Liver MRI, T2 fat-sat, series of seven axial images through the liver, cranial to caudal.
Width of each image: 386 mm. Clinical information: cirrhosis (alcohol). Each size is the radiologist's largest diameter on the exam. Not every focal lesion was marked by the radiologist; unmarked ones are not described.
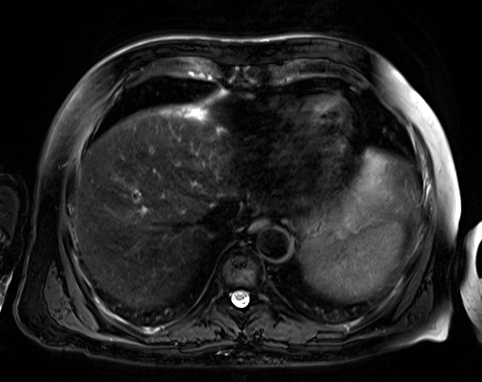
(1/7)
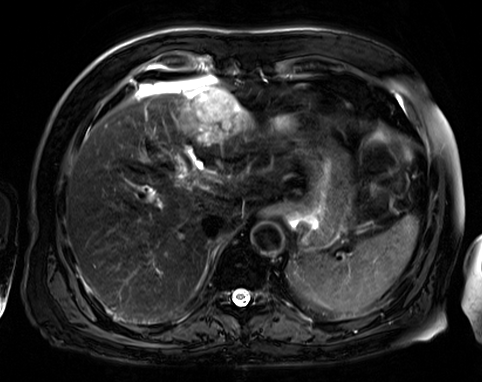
(2/7) An observation of 62 mm in segments 2 and 3 is brighter than the liver on T2.
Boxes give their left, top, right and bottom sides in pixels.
Position of the observation: left=181, top=89, right=247, bottom=143.
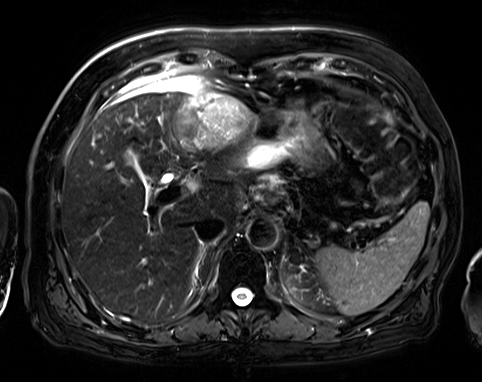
(3/7) The observation is seen again. Bounding box of the observation: left=174, top=95, right=250, bottom=152.
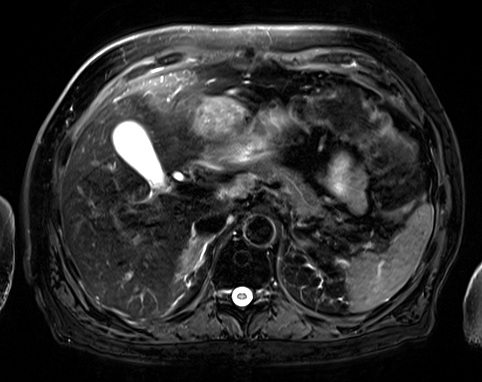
(4/7) The observation is seen again. Position of the observation: left=195, top=98, right=243, bottom=139.
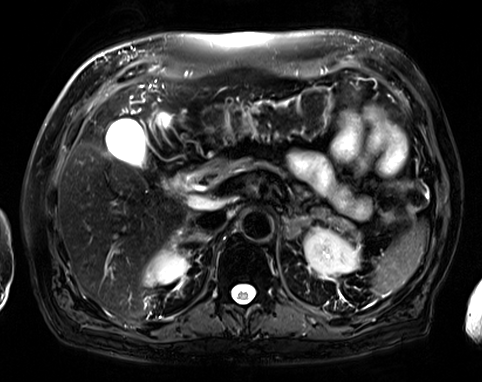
(5/7)
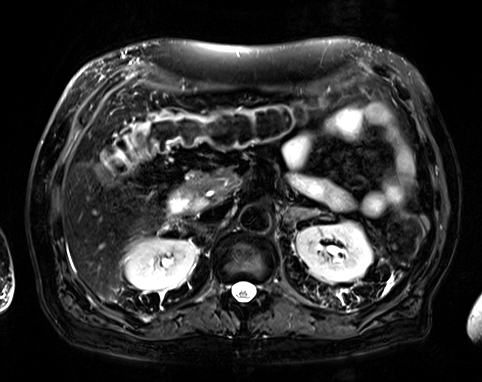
(6/7)
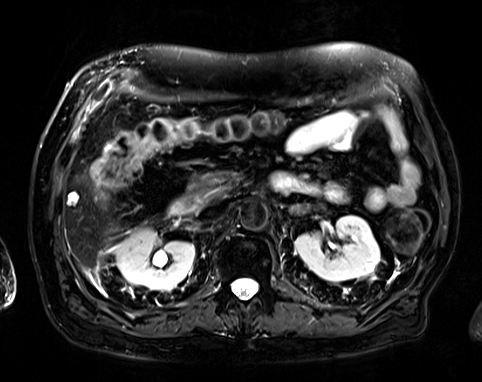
(7/7)
{"impression": "One lesion marked on this exam: 62 mm observation in segments 2 and 3, LR-5, HCC by imaging. Single tumor, early stage by the Barcelona criteria. Background liver as recorded for the exam: mild cirrhotic distortion and varices as a sign of portal hypertension."}